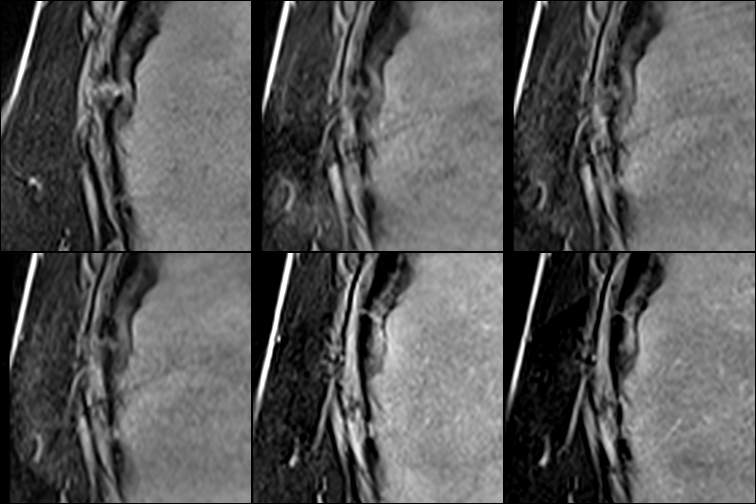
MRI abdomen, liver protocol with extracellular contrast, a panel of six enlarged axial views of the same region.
Top row, left to right: pre-contrast T1; arterial phase, first of three in one breath-hold; arterial phase, second of three in one breath-hold. Bottom row: arterial phase, third of three in one breath-hold; portal venous phase; delayed phase.
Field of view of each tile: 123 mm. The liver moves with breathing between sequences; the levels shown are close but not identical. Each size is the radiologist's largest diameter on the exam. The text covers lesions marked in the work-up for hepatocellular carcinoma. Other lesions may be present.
No hepatocellular carcinoma was diagnosed in this patient. The liver is cirrhotic.